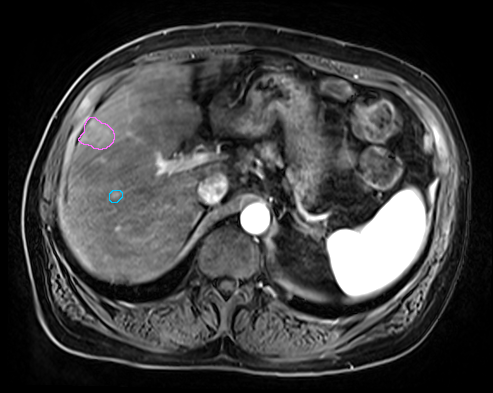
MRI abdomen, liver protocol, axial slice.
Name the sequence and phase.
Fat-suppressed T1, arterial phase.
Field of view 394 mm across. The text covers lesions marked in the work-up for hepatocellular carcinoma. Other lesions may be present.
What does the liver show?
There is a lesion of 35 mm in segment 8. It shows arterial phase hyperenhancement. It is cut away from its widest part here. This image shows a 9 mm segment 8 lesion. It is hyperenhancing in the arterial phase.
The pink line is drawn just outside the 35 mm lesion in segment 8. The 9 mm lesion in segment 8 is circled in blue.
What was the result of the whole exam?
Whole exam. The 35 mm lesion in segment 8: LR-5, biopsy-proven HCC. The 9 mm lesion in segment 8: LR-4, presumed dysplastic nodule.